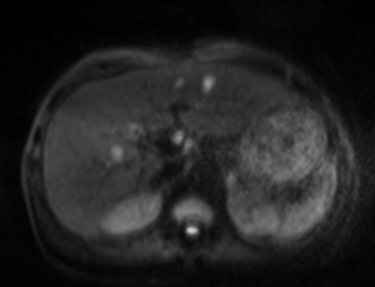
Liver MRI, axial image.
Diffusion-weighted, high b-value, b600.
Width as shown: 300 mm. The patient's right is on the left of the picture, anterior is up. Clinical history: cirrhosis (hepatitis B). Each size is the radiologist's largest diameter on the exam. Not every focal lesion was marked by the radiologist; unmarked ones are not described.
Description: There is a 14 mm segment 5 lesion. It has high signal on high b-value diffusion. Lesion of 12 mm in segment 2. It is brighter than the liver on high b-value diffusion. It is cut away from its widest part here. This image shows an 18 mm segment 2 lesion. It is markedly hyperintense on high b-value diffusion. This slice passes off its center.
Impression: Whole exam. The lesion in segment 5: LR-5, HCC by imaging. The 12 mm lesion in segment 2: LR-5, HCC by imaging. The 18 mm lesion in segment 2: LR-5, HCC by imaging.